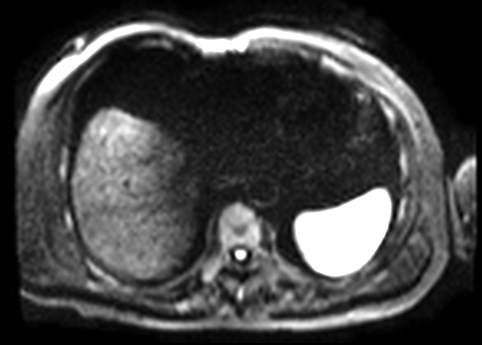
Liver MRI, transverse image.
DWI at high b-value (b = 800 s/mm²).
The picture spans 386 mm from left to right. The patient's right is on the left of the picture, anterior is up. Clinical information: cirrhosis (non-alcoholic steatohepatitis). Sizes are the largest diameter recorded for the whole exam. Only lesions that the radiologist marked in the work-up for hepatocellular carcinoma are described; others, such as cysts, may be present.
This patient had no HCC.